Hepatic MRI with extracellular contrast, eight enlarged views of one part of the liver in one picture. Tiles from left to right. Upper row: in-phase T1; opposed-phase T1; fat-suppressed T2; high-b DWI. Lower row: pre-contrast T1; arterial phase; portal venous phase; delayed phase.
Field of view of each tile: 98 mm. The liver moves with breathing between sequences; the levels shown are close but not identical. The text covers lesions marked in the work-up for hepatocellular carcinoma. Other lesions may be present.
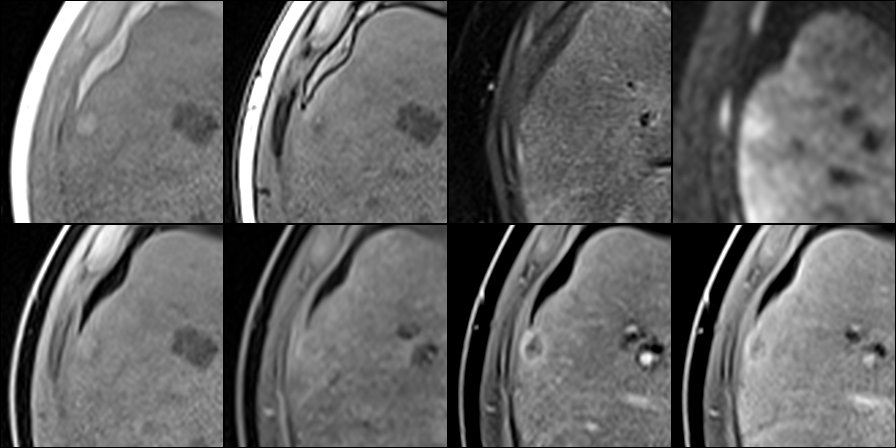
Findings: There is a nodule of 15 mm in segment 8. It has nearly the same signal as the liver on T2. It has high signal on high b-value diffusion. It is slightly brighter than the liver on pre-contrast T1. It has nearly the same signal as the liver in the arterial phase. It washes out in the portal venous phase and is bordered by an enhancing capsule. It is partly darker than the liver in the delayed phase (subtle washout). The radiologist also recorded arterial phase hyperenhancement, which is hard to see on these views.
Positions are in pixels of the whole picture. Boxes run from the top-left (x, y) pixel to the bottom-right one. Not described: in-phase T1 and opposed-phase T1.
Position of the nodule on the high-b DWI tile: (743, 108) to (774, 136).
Conclusion: 15 mm nodule in segment 8. Also recorded: fat in the lesion. LR-5, definitely HCC. HCC by imaging criteria.